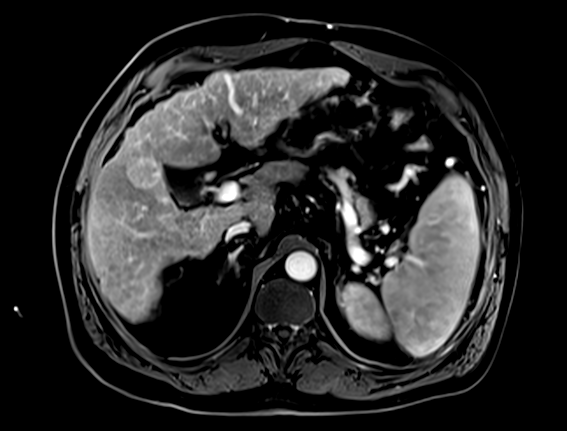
MRI abdomen, liver protocol, transverse image.
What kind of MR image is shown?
Portal venous phase T1 with fat suppression.
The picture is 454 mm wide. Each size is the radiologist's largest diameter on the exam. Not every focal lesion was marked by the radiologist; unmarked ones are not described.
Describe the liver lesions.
48 mm lesion in segment 5. It is brighter than the liver in the portal venous phase and has an enhancing capsule. It is cut away from its widest part here. Washout in the portal venous phase was recorded for this lesion but is not obvious on this image.
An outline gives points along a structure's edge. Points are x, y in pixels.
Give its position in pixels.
The outline of the lesion runs through 134,157 149,157 155,161 159,168 159,178 154,185 137,186 130,181 126,172 126,163.
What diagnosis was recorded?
Reading of the full exam: LR-5, definitely HCC. Biopsy: well differentiated hepatocellular carcinoma.